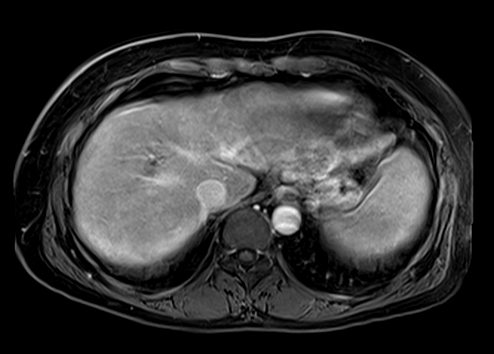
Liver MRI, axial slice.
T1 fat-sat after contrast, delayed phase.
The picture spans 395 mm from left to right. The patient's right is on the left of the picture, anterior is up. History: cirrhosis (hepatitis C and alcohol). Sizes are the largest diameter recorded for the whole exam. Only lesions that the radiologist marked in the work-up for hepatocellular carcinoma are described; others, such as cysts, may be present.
There is a 3.7 cm segment II lesion. It is about isointense to the liver in the delayed phase. Washout in the delayed phase was recorded for this lesion and is subtle at most on this image.
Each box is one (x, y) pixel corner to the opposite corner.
Position of the lesion: (295, 141) to (333, 175). With all sequences, the radiologist's category is LR-5 (definitely HCC). HCC by imaging criteria.